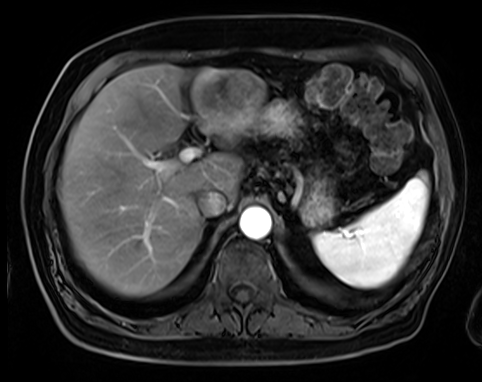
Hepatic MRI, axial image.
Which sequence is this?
T1 fat-sat after contrast, arterial phase.
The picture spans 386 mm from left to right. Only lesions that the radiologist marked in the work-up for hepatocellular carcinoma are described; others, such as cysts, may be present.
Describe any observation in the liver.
There is a 6.2 cm lesion in segments II and III. It is darker than the liver in the arterial phase. The radiologist also recorded arterial phase hyperenhancement, which is hard to see on this image.
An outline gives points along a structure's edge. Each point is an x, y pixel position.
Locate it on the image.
The outline of the lesion runs through 227,70 241,70 258,77 264,82 266,87 266,99 256,109 236,111 231,115 214,114 200,108 197,93 200,84.
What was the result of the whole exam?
Reading of the full exam: LR-5 (definitely HCC). HCC by imaging criteria.